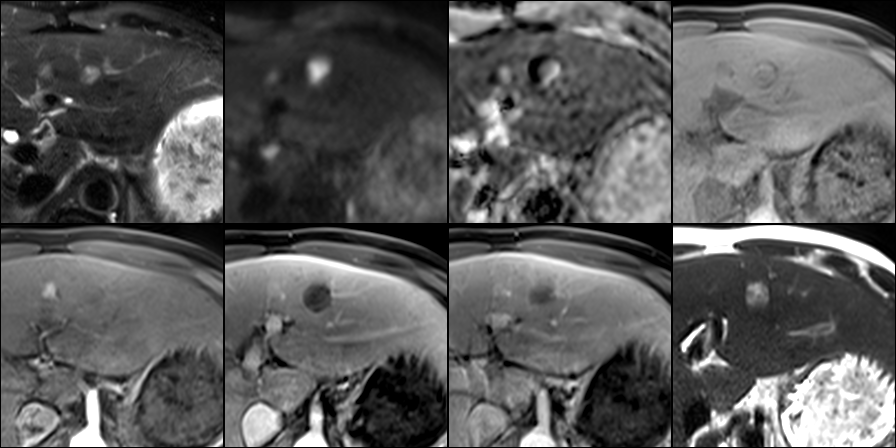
MRI abdomen, liver protocol with an extracellular gadolinium agent, a panel of eight enlarged axial views of the same region.
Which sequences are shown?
Tiles from left to right. Upper row: fat-suppressed T2; high-b DWI; ADC map; pre-contrast T1. Lower row: arterial phase; portal venous phase; delayed phase; T2 HASTE.
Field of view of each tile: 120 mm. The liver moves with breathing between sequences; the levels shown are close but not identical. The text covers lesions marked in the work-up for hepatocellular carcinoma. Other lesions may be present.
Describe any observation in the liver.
An observation of 18 mm in segment 2 is seen. It is hyperintense on T2. It is much brighter than the liver on high b-value diffusion. It is visible on the ADC map. It is about isointense to the liver on pre-contrast T1. It has nearly the same signal as the liver in the arterial phase. It washes out in the portal venous phase. It washes out in the delayed phase. The radiologist also recorded an enhancing capsule. Arterial phase hyperenhancement was recorded for this lesion but is not obvious on these views.
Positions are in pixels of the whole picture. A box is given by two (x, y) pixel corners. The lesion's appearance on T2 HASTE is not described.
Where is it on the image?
Position of the 18 mm observation in segment 2 on the pre-contrast T1 tile: (752, 62)-(777, 87). Position of the 18 mm observation in segment 2 on the high-b DWI tile: (304, 56)-(331, 81).
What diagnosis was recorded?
18 mm observation in segment 2. Major LI-RADS features recorded: arterial phase hyperenhancement, washout and an enhancing capsule. Also recorded: blood products in the lesion and necrosis. LI-RADS category LR-5 (definitely HCC). HCC by imaging criteria. Another marked finding is an observation of 12 mm in segment 2 (LR-5, HCC by imaging).